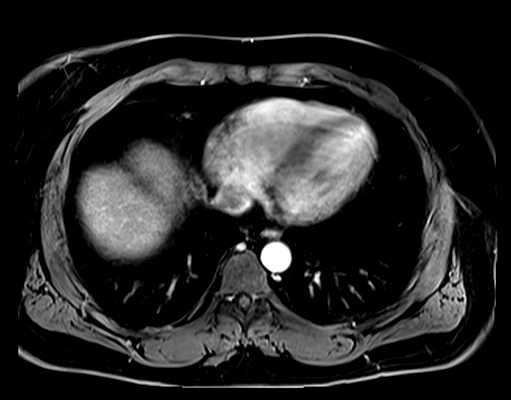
MRI abdomen, liver protocol, axial slice.
T1 fat-sat after contrast, portal venous phase.
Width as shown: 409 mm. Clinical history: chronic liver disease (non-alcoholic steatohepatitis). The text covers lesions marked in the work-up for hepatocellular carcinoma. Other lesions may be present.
IMPRESSION: This patient had no HCC.
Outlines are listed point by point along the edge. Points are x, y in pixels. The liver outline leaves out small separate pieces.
Liver outline: 145,146 159,151 175,168 179,179 179,201 170,214 170,222 165,233 155,244 134,256 117,256 101,248 91,235 82,212 80,201 82,189 88,179 103,171 125,171 129,167 134,151.